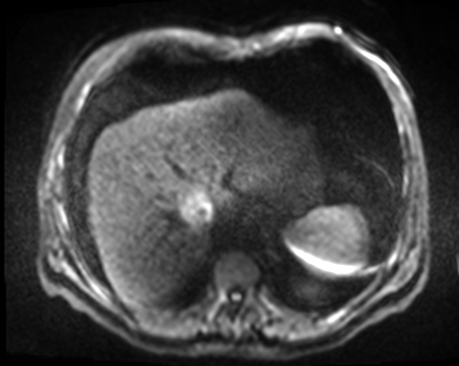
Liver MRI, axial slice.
Diffusion-weighted, high b-value (b = 800).
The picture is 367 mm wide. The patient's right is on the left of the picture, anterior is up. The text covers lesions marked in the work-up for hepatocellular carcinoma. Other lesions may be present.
This image shows a 28 mm segment VIII observation. It is much brighter than the liver on high b-value diffusion.
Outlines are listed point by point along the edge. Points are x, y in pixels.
Outline of the observation: (197, 194) (206, 195) (211, 202) (211, 219) (208, 222) (201, 222) (198, 224) (195, 222) (188, 222) (183, 214) (183, 208) (187, 204) (189, 198).